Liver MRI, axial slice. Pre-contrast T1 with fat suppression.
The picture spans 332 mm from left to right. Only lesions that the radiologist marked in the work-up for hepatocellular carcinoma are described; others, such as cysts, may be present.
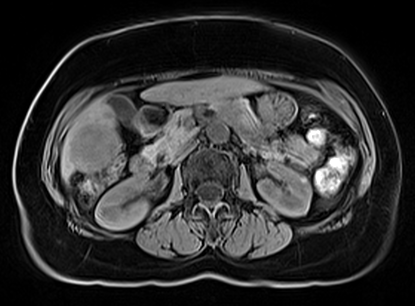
Description: A 4.7 cm observation in segment 5 is seen. It has low signal on pre-contrast T1.
IMPRESSION: Reading of the full exam: LR-5 (definitely HCC). Tissue diagnosis: well differentiated HCC.